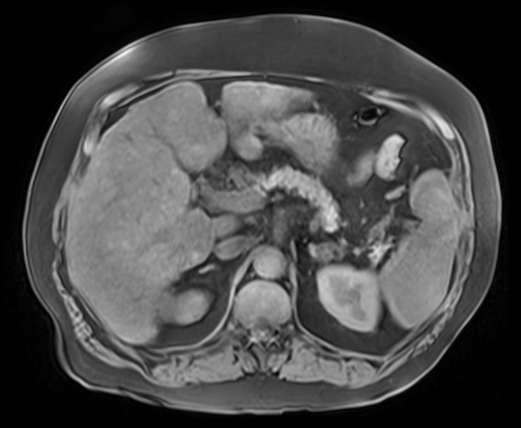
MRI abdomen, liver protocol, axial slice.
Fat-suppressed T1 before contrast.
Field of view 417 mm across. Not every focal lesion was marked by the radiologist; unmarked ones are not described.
Description: A 2.5 cm segment 3 observation is seen. It is hyperintense on pre-contrast T1.
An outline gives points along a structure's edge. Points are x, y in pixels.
Outline of the observation: (244, 136) (250, 136) (257, 139) (261, 149) (260, 155) (258, 157) (251, 159) (242, 155) (237, 146) (237, 143).